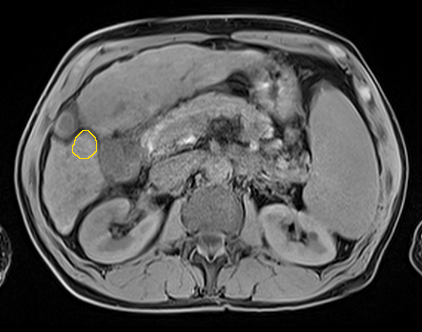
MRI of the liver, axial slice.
Pre-contrast T1 with fat suppression.
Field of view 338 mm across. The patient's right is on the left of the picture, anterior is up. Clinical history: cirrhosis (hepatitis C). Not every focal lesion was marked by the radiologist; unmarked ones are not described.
Reading: A 2.9 cm segment V lesion is seen. It is about isointense to the liver on pre-contrast T1. It is cut away from its widest part here.
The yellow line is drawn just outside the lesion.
Summary: On the whole exam it was read as LI-RADS LR-5. Biopsy: well differentiated hepatocellular carcinoma.